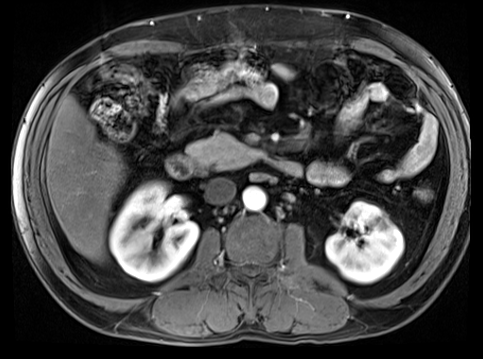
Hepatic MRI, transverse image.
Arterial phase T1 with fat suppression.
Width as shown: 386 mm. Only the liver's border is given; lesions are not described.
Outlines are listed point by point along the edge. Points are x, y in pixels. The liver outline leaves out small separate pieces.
Liver outline: 70,98 77,106 86,124 89,136 97,143 114,152 121,162 118,182 105,208 102,219 101,261 78,246 71,238 54,204 51,192 50,157 53,136 61,110.